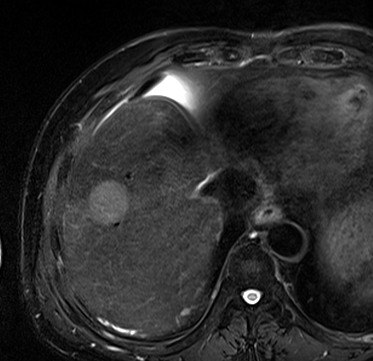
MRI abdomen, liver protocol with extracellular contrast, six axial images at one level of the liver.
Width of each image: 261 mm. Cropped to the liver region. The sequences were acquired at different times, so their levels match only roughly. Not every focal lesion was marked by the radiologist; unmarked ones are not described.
Image 1 of 6: T2 fat-sat. A 3.7 cm segment 8 mass is brighter than the liver on T2.
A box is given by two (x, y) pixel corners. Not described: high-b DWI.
Bounding box of the mass: (89, 181)-(128, 222).
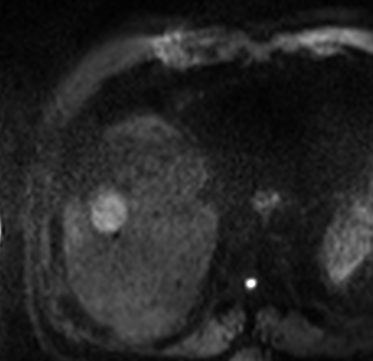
Image 2 of 6: DWI at high b-value (b = 600 s/mm²).
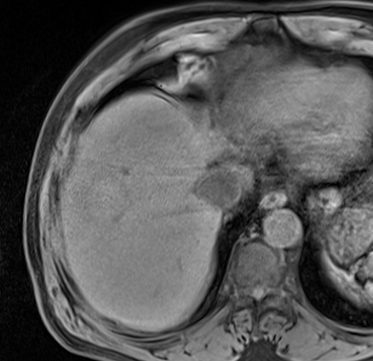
Image 3 of 6: Pre-contrast T1 with fat suppression. The mass is about isointense to the liver on pre-contrast T1. Position of the mass: (86, 178)-(124, 217).
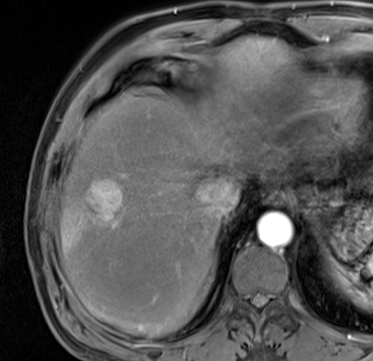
Image 4 of 6: Fat-suppressed T1, arterial phase. The mass shows arterial phase hyperenhancement. The mass lies within (88, 181)-(121, 219).
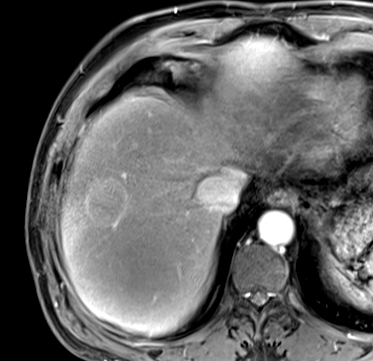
Image 5 of 6: Fat-suppressed T1, portal venous phase. The mass has nearly the same signal as the liver in the portal venous phase and has an enhancing capsule. The mass lies within (87, 180)-(125, 226).
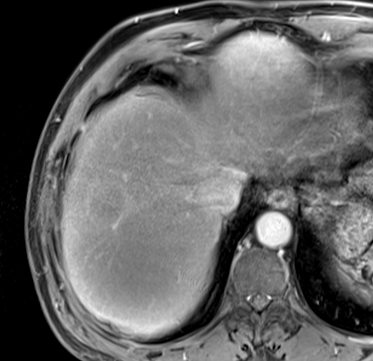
Image 6 of 6: Delayed phase T1 with fat suppression. The mass shows subtle washout in the delayed phase and is bordered by an enhancing capsule. Position of the mass: (89, 185)-(124, 227).
Summary: Mass of 3.7 cm in segment 8. Major features: arterial phase hyperenhancement, washout and an enhancing capsule. LR-5 (definitely HCC). Biopsy: moderately differentiated hepatocellular carcinoma.